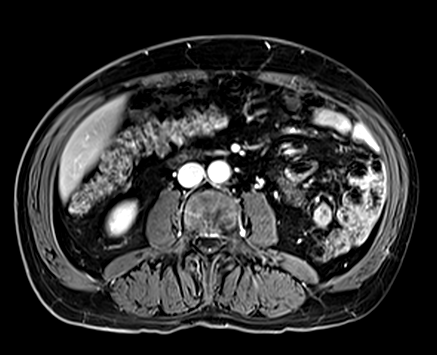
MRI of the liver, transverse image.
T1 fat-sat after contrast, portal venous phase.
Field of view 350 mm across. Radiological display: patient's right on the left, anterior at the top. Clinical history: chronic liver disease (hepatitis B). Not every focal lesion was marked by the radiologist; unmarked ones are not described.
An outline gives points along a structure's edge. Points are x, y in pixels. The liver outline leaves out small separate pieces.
The liver's border passes through 122,97 125,99 120,110 117,125 104,139 97,153 85,167 70,194 66,198 62,194 63,156 65,154 66,147 77,133 78,129 93,114 111,105.